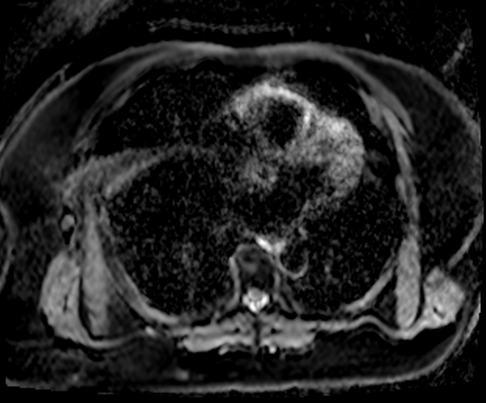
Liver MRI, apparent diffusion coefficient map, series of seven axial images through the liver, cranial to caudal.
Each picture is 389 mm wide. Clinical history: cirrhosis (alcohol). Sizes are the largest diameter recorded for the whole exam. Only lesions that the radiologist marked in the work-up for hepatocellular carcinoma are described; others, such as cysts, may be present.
Image 1
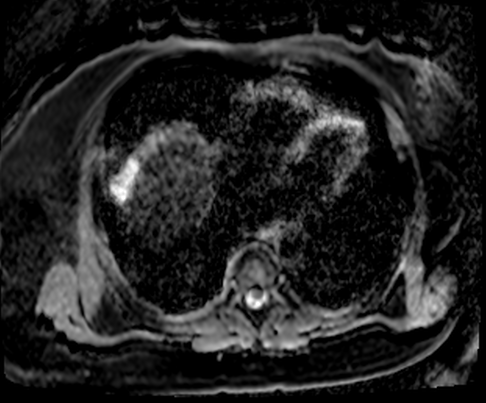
Image 2
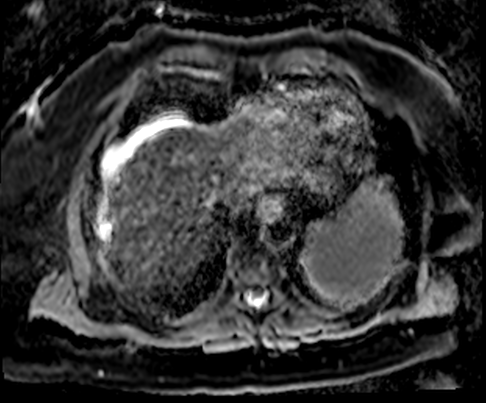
Image 3
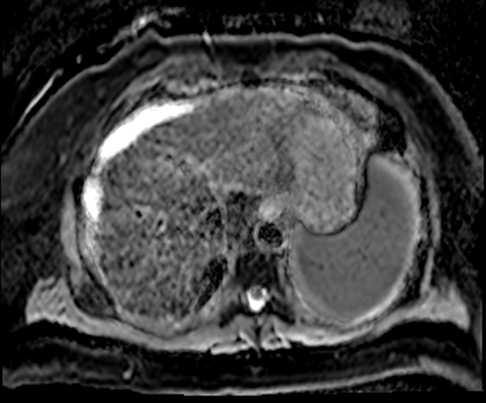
Image 4
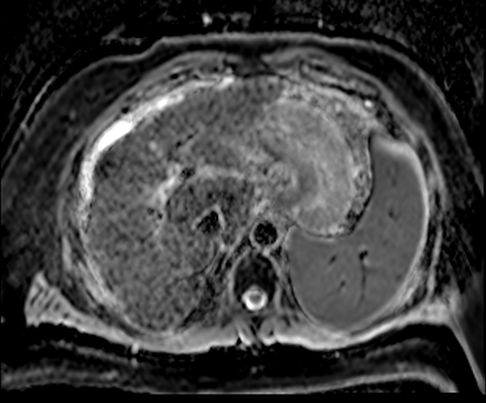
Image 5
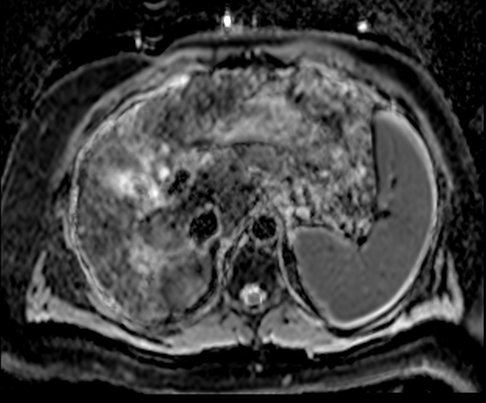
Image 6
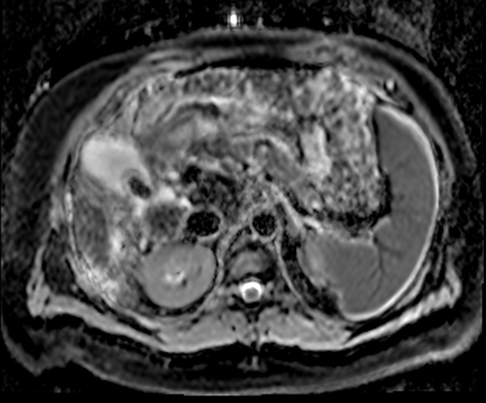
Image 7
Conclusion: This patient had no HCC.